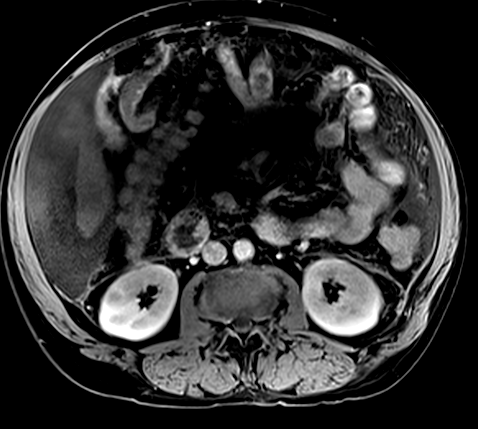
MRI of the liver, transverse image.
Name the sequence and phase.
T1 fat-sat after contrast, portal venous phase.
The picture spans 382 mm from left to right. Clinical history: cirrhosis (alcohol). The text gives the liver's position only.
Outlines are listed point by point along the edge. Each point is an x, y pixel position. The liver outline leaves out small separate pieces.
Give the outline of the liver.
The outline of the liver runs through (82, 144) (91, 148) (98, 154) (99, 161) (103, 168) (104, 181) (108, 190) (108, 200) (90, 230) (82, 227) (81, 219) (79, 217) (79, 204) (77, 202) (77, 172) (79, 170).